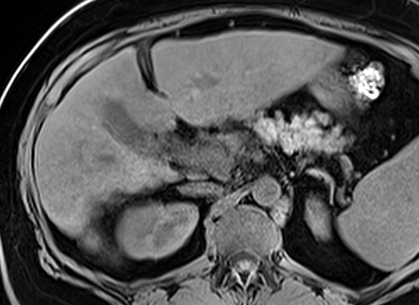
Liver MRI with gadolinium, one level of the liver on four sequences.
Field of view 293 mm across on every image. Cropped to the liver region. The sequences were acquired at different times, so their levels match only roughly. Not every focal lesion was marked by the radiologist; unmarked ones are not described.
Image 1: Unenhanced T1 fat-sat.
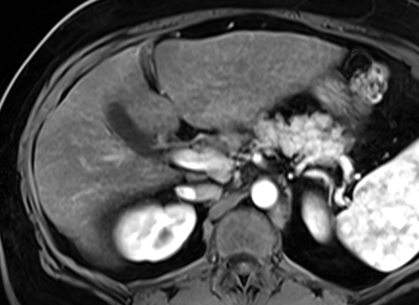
Image 2: T1 fat-sat after contrast, arterial phase.
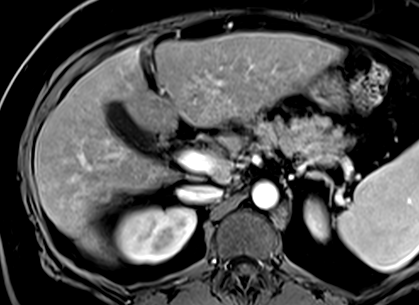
Image 3: Fat-suppressed T1, portal venous phase.
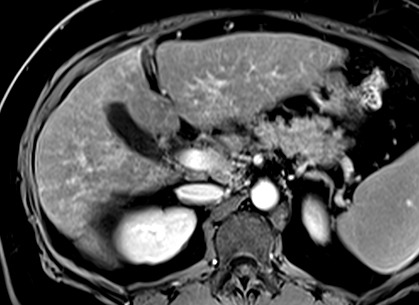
Image 4: Delayed phase T1 with fat suppression.
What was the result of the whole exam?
No HCC was found on this exam. Background: cirrhosis.